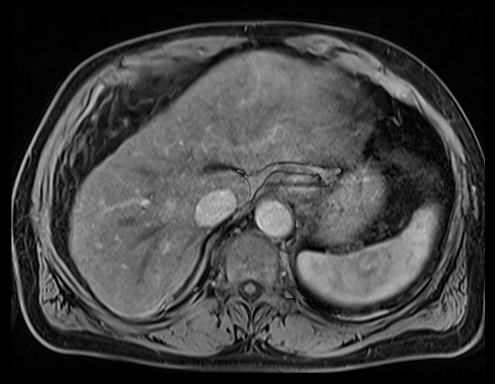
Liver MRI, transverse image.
Fat-suppressed T1, arterial phase.
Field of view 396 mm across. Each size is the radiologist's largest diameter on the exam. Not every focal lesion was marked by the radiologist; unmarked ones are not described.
FINDINGS: A 21 mm lesion in segment 6 is seen. It enhances more than the liver in the arterial phase.
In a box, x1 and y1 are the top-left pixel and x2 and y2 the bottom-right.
The lesion lies within x1=167 y1=192 x2=184 y2=216.